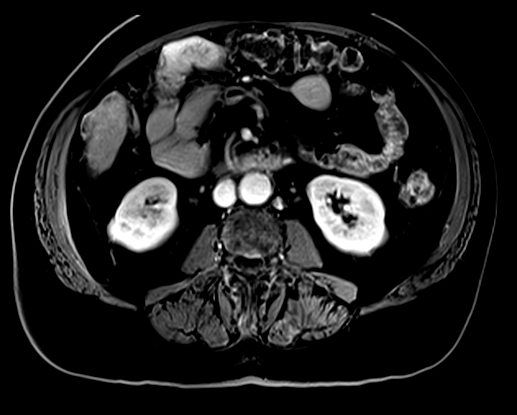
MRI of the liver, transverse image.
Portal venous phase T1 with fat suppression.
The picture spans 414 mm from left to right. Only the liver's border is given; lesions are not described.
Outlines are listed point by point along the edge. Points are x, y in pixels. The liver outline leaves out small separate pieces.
The outline of the liver runs through (115, 102) (117, 102) (125, 111) (125, 129) (111, 162) (107, 165) (101, 165) (91, 160) (87, 154) (90, 135) (102, 113).